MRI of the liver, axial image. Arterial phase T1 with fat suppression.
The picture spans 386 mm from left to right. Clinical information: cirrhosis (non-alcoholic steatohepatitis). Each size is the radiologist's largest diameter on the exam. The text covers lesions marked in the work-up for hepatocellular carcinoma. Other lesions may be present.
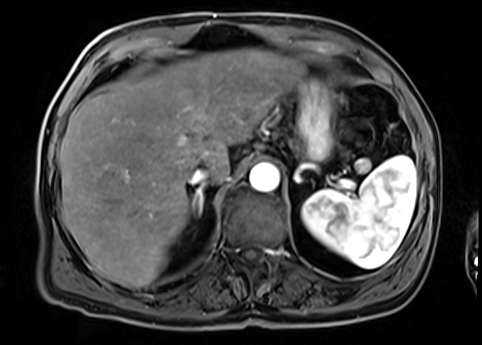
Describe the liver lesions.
This patient had no HCC.